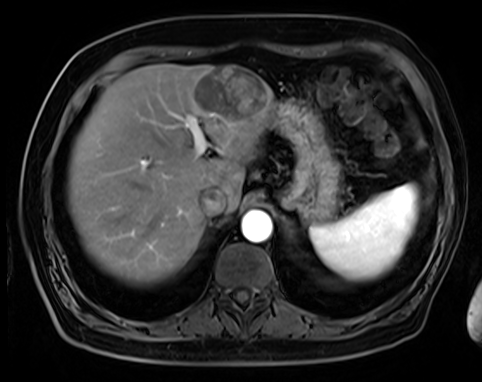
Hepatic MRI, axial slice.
Arterial phase T1 with fat suppression.
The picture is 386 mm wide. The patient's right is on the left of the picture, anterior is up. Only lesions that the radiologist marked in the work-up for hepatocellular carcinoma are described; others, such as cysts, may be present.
Lesion of 6.2 cm in segments II and III. It is darker than the liver in the arterial phase. Arterial phase hyperenhancement was recorded for this lesion but is not obvious on this image.
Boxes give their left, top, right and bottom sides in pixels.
Position of the lesion: left=194, top=64, right=268, bottom=120. Reading of the full exam: LI-RADS category LR-5 (definitely HCC). HCC by imaging criteria.